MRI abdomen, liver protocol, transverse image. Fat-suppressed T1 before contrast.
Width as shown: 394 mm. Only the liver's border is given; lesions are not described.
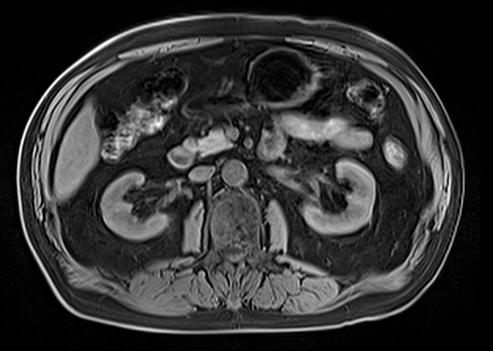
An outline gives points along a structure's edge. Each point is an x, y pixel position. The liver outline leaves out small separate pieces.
Liver outline: (88, 102) (95, 112) (95, 132) (98, 135) (99, 141) (98, 163) (82, 189) (71, 198) (68, 198) (65, 201) (60, 201) (57, 192) (57, 160) (60, 141) (66, 130) (69, 128) (72, 120).